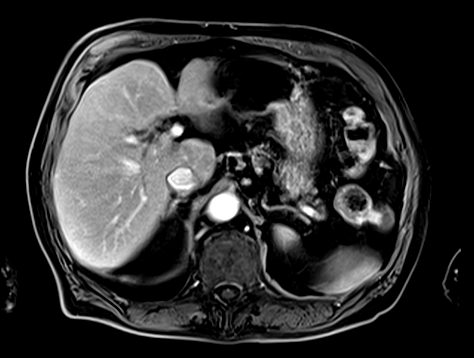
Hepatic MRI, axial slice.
T1 fat-sat after contrast, portal venous phase.
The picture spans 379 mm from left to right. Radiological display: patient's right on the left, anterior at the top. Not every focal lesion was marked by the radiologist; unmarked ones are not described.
Impression: No hepatocellular carcinoma was diagnosed in this patient. Background: cirrhosis.